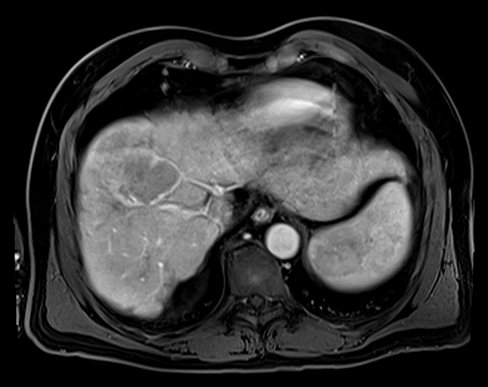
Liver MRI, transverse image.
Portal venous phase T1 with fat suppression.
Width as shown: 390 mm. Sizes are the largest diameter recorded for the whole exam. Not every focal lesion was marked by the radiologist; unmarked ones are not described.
- Findings: 7.0 cm mass in segment 8. It shows washout in the portal venous phase and has an enhancing capsule.
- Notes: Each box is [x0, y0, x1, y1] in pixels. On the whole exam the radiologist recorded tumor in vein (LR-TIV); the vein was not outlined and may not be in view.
- Position: Bounding box of the mass: [104, 150, 180, 204].
- Impression: Recorded diagnosis: HCC.